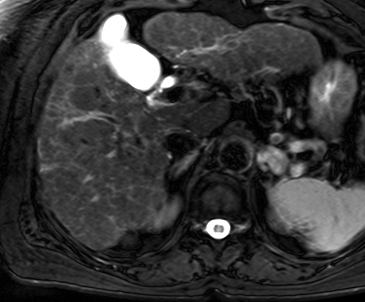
MRI of the liver with an extracellular gadolinium agent, six axial images at one level of the liver.
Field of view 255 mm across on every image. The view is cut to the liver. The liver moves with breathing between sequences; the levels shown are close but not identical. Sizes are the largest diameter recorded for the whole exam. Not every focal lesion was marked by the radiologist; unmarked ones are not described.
Image 1 of 6: T2 with fat suppression.
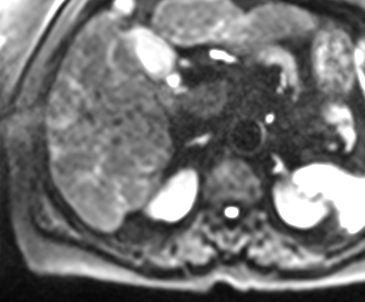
Image 2 of 6: DWI at high b-value, b800.
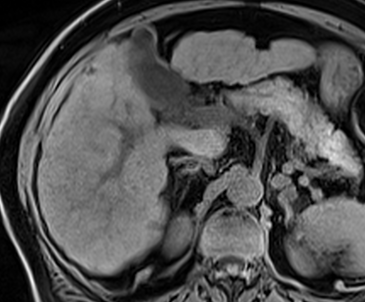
Image 3 of 6: Fat-suppressed T1 before contrast.
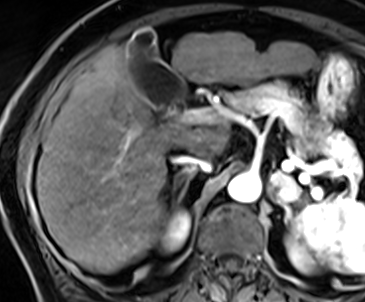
Image 4 of 6: Fat-suppressed T1, arterial phase.
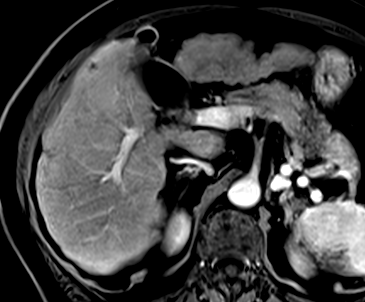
Image 5 of 6: T1 fat-sat after contrast, portal venous phase.
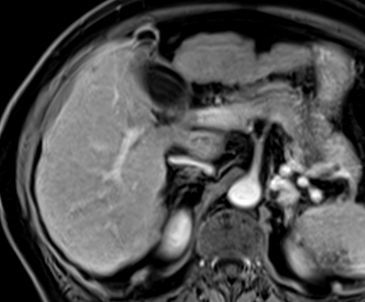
Image 6 of 6: Fat-suppressed T1, delayed phase.
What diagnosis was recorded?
No HCC was found on this exam. The liver is cirrhotic.